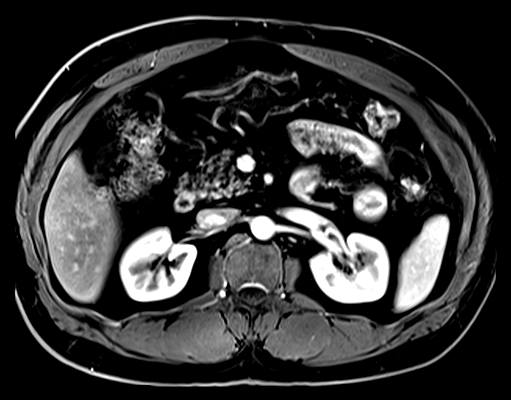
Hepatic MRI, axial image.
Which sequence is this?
T1 fat-sat after contrast, portal venous phase.
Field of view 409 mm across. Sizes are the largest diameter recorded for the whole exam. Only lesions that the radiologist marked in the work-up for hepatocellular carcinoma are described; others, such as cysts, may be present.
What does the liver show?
No HCC was found on this exam. No cirrhosis was recorded.
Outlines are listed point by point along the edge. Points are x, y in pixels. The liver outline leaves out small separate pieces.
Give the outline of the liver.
The outline of the liver runs through (73, 156) (76, 156) (78, 160) (78, 170) (81, 176) (81, 181) (94, 194) (104, 199) (109, 204) (112, 212) (112, 218) (114, 220) (114, 242) (112, 244) (111, 259) (108, 263) (108, 268) (101, 281) (100, 287) (92, 298) (77, 297) (63, 284) (57, 274) (54, 253) (49, 241) (48, 228) (46, 226) (46, 212) (48, 210) (49, 201) (65, 165).